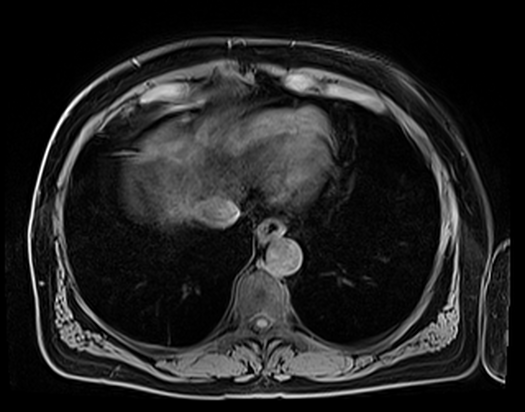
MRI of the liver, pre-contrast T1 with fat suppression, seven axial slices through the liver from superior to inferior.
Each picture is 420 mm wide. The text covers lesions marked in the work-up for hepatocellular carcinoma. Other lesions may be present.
(1/7)
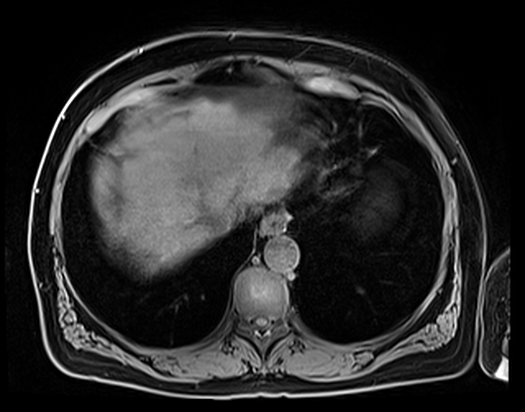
(2/7)
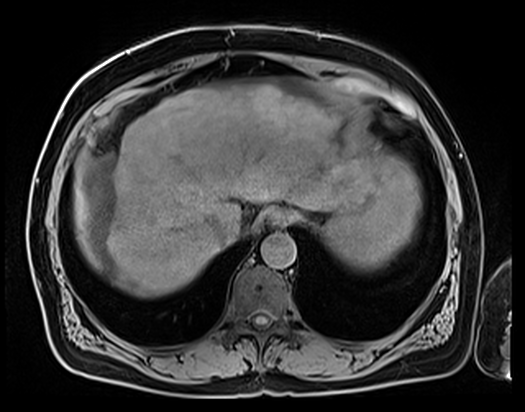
(3/7)
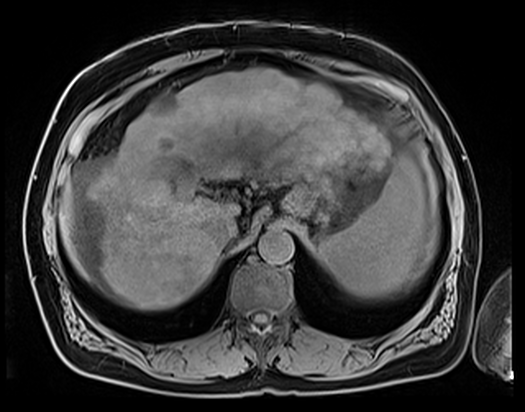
(4/7)
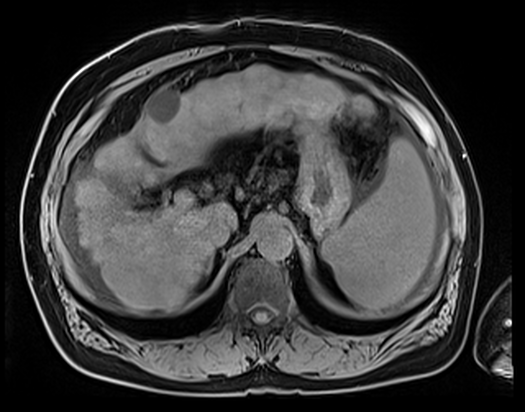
(5/7)
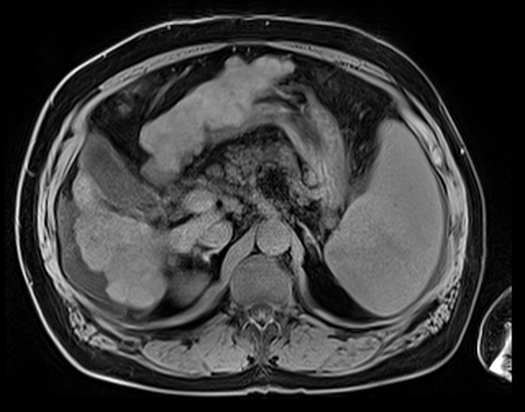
(6/7)
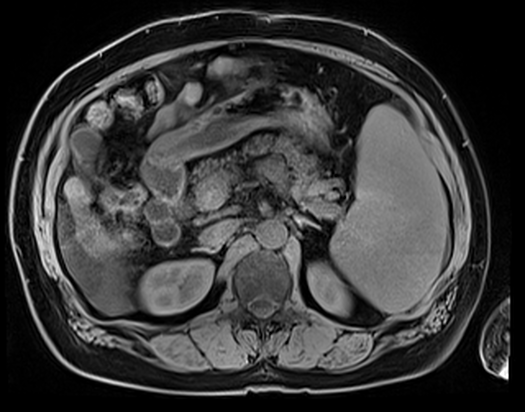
(7/7)
{"impression": "This patient had no HCC. The liver is cirrhotic."}